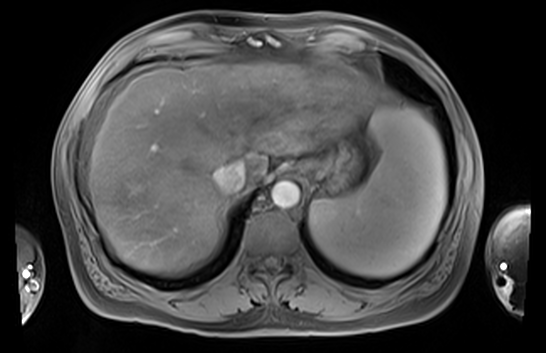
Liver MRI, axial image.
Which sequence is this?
T1 fat-sat after contrast, arterial phase.
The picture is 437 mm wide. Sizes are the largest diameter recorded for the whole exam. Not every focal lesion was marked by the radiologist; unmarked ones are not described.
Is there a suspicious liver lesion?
There is an 18 mm lesion in segment VII. It is hyperenhancing in the arterial phase. It is cut away from its widest part here.
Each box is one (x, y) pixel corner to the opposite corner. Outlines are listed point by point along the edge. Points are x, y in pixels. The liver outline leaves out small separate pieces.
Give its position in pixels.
The lesion lies within (129, 183) to (140, 192).
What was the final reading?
Reading of the full exam: LR-5, definitely HCC. HCC by imaging criteria.
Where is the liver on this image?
Liver outline: 264,56 315,56 318,59 325,59 338,64 345,64 355,69 362,76 365,88 364,106 360,115 352,126 337,140 333,140 329,144 322,145 306,157 276,162 265,176 263,182 261,184 257,184 246,197 236,212 236,215 224,229 219,248 190,278 185,281 177,281 173,283 171,281 160,281 157,278 142,275 135,268 121,261 116,256 99,224 96,209 92,203 91,194 89,192 91,128 99,111 103,107 106,99 111,96 113,91 125,79 133,76 139,71 143,71 157,62 171,61 173,59 199,59 201,57.